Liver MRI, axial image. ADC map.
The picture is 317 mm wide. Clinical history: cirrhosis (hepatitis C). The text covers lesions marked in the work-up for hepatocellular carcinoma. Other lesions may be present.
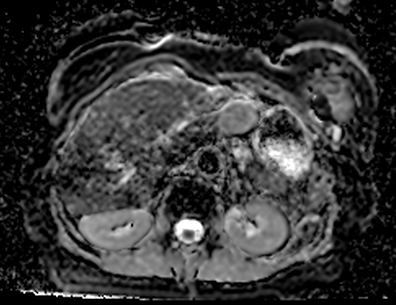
There is a mass of 32 mm in the liver. It is bright on the ADC map.